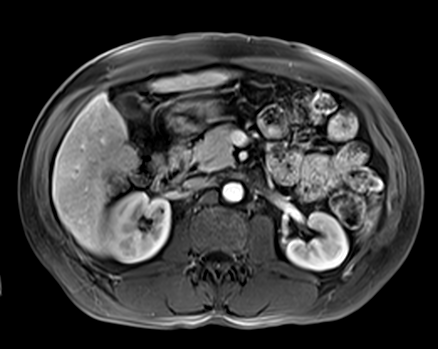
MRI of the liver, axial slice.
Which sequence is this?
Fat-suppressed T1, portal venous phase.
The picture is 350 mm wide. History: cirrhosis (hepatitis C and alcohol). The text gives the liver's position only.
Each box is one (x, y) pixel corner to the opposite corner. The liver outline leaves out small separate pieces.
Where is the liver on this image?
Bounding box of the liver: (55, 94) to (126, 254). Another part of it: (154, 70) to (226, 91).